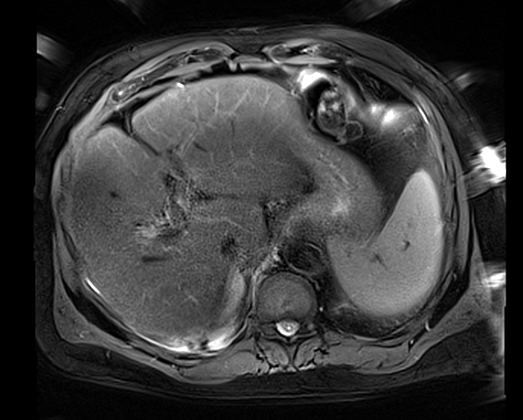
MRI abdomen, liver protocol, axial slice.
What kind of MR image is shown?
Fat-suppressed T2.
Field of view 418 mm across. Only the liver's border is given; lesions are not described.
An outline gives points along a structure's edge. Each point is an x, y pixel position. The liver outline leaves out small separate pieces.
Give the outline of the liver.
The liver's border passes through 230,76 249,76 268,83 281,90 292,101 298,112 293,147 301,164 302,181 290,193 264,197 257,203 264,223 264,235 261,245 245,262 232,235 226,235 220,241 222,257 243,278 243,293 231,314 217,327 195,333 151,333 136,327 122,316 98,286 87,263 75,223 76,179 81,160 92,140 102,130 110,127 143,147 158,165 164,204 157,214 139,219 136,226 139,232 156,241 168,241 178,236 196,207 212,203 221,194 206,193 195,179 191,167 176,153 160,150 146,142 134,130 134,115 176,87 209,78.